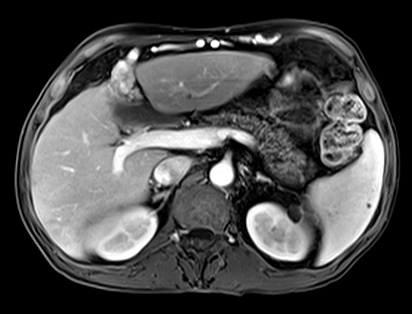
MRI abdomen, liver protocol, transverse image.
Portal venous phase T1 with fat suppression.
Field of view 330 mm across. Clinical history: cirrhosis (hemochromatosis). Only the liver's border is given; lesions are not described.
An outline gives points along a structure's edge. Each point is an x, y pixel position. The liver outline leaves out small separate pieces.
Liver outline: 198,52 261,53 263,55 270,56 273,62 273,68 264,77 252,83 227,104 224,104 214,111 199,114 160,113 157,110 147,107 127,106 119,116 119,123 129,130 155,129 164,133 171,143 171,150 156,169 153,175 153,188 146,200 136,205 122,206 105,211 95,221 91,228 91,234 89,236 91,238 91,253 83,260 72,255 69,250 61,245 49,233 32,206 31,159 37,145 50,125 52,118 71,99 77,98 90,89 107,81 114,73 114,70 120,65 128,66 132,69 136,65 141,65 154,59 172,58 175,56.